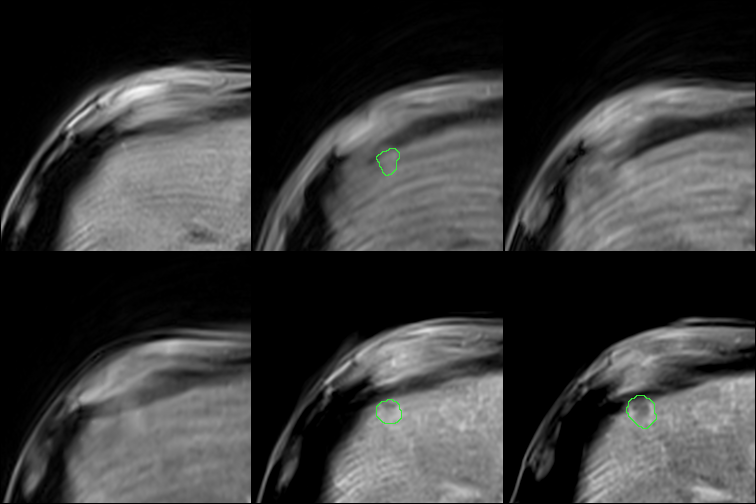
Hepatic MRI with extracellular contrast, a panel of six enlarged axial views of the same region.
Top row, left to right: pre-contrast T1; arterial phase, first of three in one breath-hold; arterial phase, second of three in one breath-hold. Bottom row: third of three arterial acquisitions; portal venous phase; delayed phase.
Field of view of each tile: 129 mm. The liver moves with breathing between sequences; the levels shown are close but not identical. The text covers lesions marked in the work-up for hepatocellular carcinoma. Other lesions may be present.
Description: This image shows a lesion of 17 mm in segment 8. It is brighter than the liver in the arterial phase. It shows subtle washout in the portal venous phase. It washes out in the delayed phase. It has no correlate on pre-contrast T1. The radiologist also recorded an enhancing capsule. These views pass off its widest part.
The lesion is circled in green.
Conclusion: 17 mm lesion in segment 8. Major features: arterial phase hyperenhancement, washout and an enhancing capsule. LR-5 (definitely HCC). HCC by imaging criteria.